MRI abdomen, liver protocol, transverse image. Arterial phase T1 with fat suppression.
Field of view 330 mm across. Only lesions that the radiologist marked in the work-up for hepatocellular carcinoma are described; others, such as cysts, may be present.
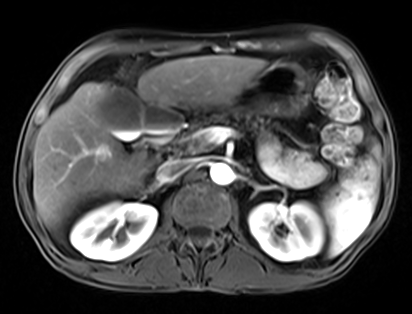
Reading: An observation of 1.5 cm in segment 5 is seen. It shows arterial phase hyperenhancement.
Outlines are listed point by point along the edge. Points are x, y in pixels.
The outline of the observation runs through (102, 144) (107, 145) (108, 147) (106, 149) (105, 158) (103, 160) (99, 160) (96, 157) (96, 151).
Impression: With all sequences, the radiologist's category is LI-RADS LR-4. Biopsy showed moderately differentiated hepatocellular carcinoma.